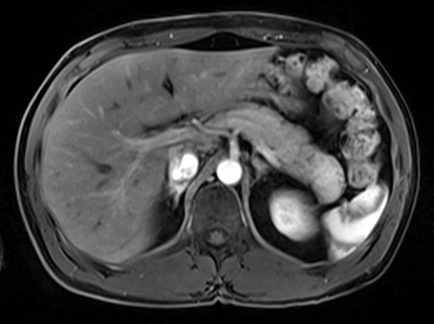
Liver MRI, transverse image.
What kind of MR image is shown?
Fat-suppressed T1, arterial phase.
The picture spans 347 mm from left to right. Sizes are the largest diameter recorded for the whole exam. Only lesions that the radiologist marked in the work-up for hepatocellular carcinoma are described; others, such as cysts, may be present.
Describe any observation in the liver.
No hepatocellular carcinoma was diagnosed in this patient. Chronic liver disease without cirrhosis.
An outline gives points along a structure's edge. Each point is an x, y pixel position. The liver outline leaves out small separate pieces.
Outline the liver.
The outline of the liver runs through 274,48 254,71 247,91 237,101 203,110 179,110 166,119 142,125 136,136 124,137 121,140 132,153 134,163 142,163 149,153 156,150 167,151 153,208 152,230 141,248 131,255 113,258 85,247 68,233 54,213 43,187 43,159 53,120 80,84 103,67 126,56 174,51 237,55.